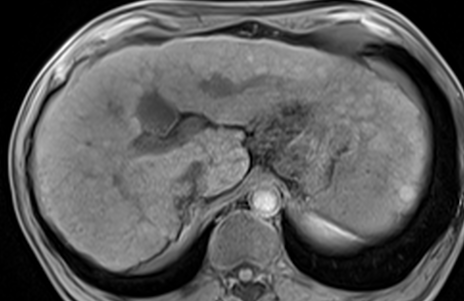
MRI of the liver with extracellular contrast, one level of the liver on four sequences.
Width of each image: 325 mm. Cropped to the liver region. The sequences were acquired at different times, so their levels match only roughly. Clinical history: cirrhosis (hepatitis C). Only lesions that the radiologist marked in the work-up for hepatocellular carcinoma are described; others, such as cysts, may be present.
Image 1: Unenhanced T1 fat-sat. The 15 mm nodule in segment VII cannot be told from the liver on pre-contrast T1.
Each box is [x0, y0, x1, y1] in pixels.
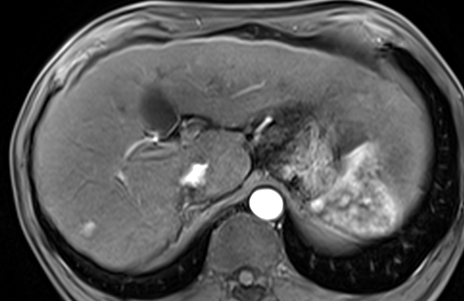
Image 2: Fat-suppressed T1, arterial phase. The nodule is hyperenhancing in the arterial phase. The nodule lies within [81, 222, 95, 237].
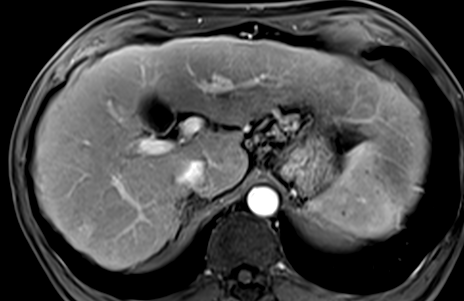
Image 3: Fat-suppressed T1, portal venous phase. The nodule stays brighter than the liver in the portal venous phase (no washout). Position of the nodule: [80, 223, 94, 235].
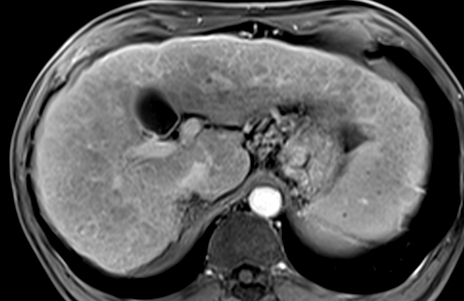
Image 4: Delayed phase T1 with fat suppression. The nodule is partly darker than the liver in the delayed phase (subtle washout) and has an enhancing capsule. Position of the nodule: [83, 223, 97, 237].
LI-RADS category LR-5 (definitely HCC). HCC by imaging criteria.